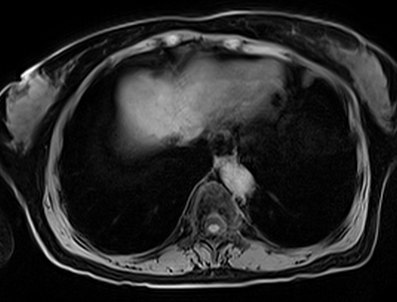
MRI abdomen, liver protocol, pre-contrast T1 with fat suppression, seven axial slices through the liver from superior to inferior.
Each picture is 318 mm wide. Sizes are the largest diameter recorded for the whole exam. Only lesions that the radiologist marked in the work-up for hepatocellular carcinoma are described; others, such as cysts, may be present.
Image 1 of 7
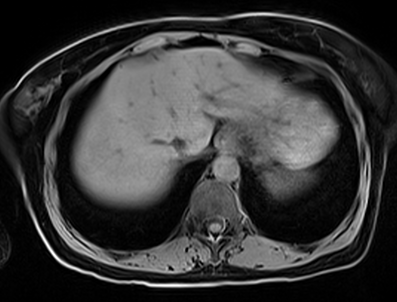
Image 2 of 7
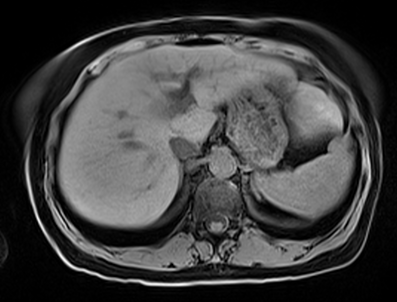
Image 3 of 7
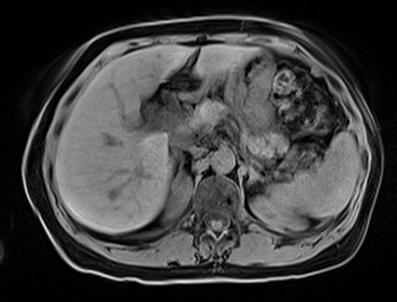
Image 4 of 7: A 14 mm nodule in segment VI is hypointense on pre-contrast T1.
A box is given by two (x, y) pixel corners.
Position of the nodule: (106, 188)-(119, 202).
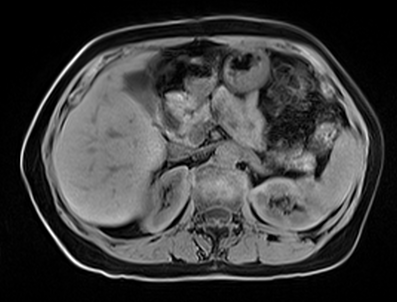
Image 5 of 7
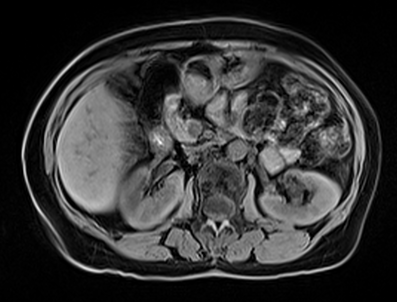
Image 6 of 7
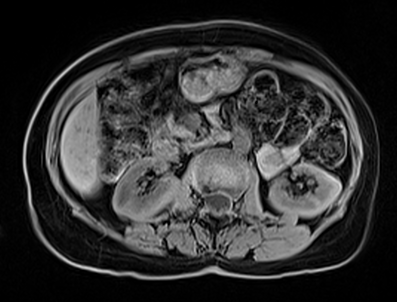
Image 7 of 7
Summary: One lesion marked on this exam: nodule of 14 mm in segment VI, LR-M, biopsy-proven HCC. Recorded pattern: single tumor; Barcelona criteria: very early stage. Known cirrhosis. Background liver as recorded for the exam: no cirrhotic distortion.